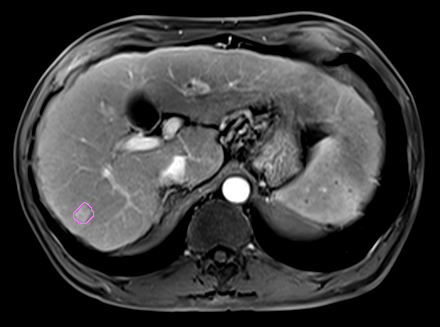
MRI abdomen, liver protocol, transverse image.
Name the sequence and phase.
Fat-suppressed T1, portal venous phase.
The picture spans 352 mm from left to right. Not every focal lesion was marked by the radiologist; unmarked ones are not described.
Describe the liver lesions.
15 mm observation in segment VII. It remains hyperintense to the liver in the portal venous phase without washout.
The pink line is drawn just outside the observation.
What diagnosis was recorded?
With all sequences, the radiologist's category is LI-RADS category LR-5 (definitely HCC). Diagnosed as hepatocellular carcinoma on imaging.